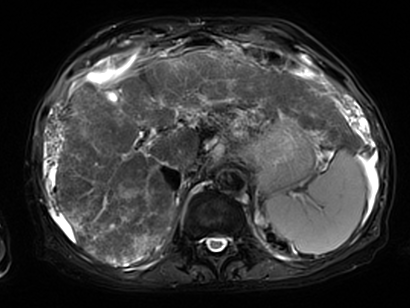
Liver MRI, transverse image.
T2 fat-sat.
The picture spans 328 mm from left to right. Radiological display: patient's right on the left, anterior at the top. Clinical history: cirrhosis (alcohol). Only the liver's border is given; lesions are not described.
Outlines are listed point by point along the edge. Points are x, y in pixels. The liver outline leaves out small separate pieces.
The liver's border passes through 194,55 211,55 236,66 288,79 323,95 360,144 339,142 328,130 309,129 296,115 280,109 274,116 253,123 246,141 231,141 228,145 219,124 205,124 188,115 171,115 134,133 128,142 130,153 140,153 172,134 196,136 196,148 190,161 158,165 164,186 173,195 163,235 143,250 125,257 97,255 81,241 59,199 59,171 68,142 72,101 80,90 89,87 100,98 124,105 121,84.